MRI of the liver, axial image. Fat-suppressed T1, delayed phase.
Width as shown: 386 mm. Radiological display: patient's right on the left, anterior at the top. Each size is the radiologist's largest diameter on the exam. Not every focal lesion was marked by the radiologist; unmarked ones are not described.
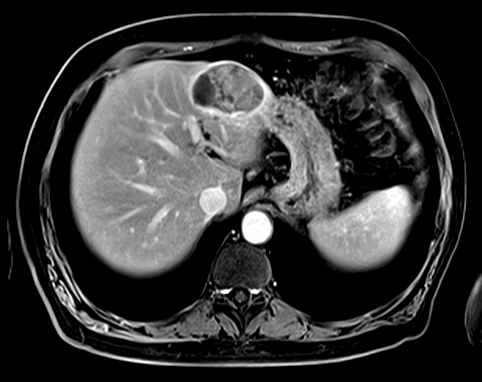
A lesion of 62 mm in segments 2 and 3 is seen. It shows washout in the delayed phase and has an enhancing capsule.
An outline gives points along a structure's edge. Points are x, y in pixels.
The outline of the lesion runs through 217,64 236,64 262,80 267,95 263,107 258,112 238,120 228,120 213,110 203,110 197,104 196,88 200,76. With all sequences, the radiologist's category is LR-5, definitely HCC. Diagnosed as hepatocellular carcinoma on imaging.